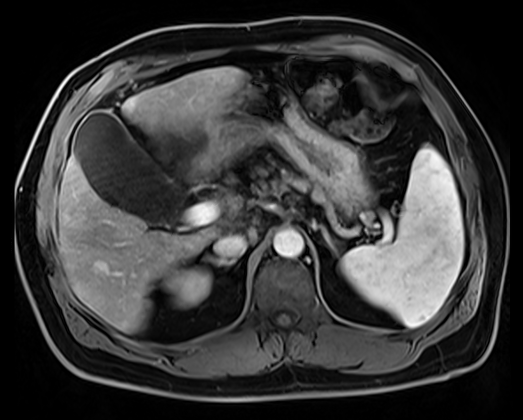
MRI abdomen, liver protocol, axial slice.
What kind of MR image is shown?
T1 fat-sat after contrast, arterial phase.
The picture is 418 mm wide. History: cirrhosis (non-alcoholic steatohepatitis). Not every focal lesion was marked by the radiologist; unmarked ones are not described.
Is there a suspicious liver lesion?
Nodule of 21 mm in segment 6. It enhances more than the liver in the arterial phase.
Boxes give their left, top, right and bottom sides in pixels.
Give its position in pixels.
The nodule lies within left=93, top=259, right=108, bottom=278.